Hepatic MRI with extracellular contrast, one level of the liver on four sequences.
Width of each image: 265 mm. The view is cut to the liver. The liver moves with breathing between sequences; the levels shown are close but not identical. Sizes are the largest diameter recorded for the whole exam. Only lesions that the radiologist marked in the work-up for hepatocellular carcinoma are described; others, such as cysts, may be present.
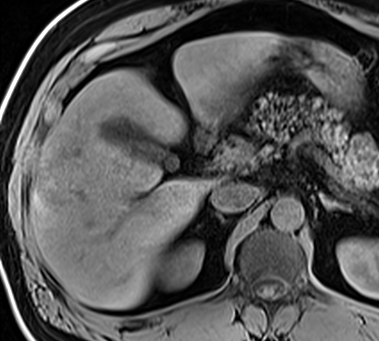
Image 1: Unenhanced T1 fat-sat.
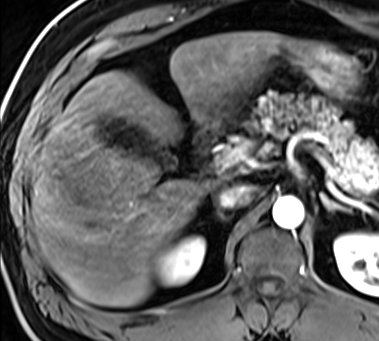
Image 2: Fat-suppressed T1, arterial phase.
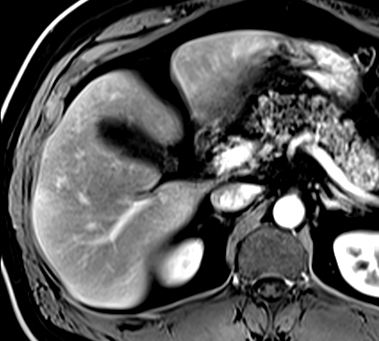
Image 3: T1 fat-sat after contrast, portal venous phase.
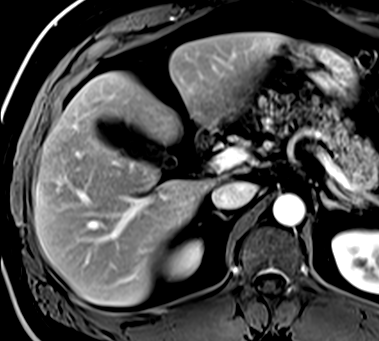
Image 4: Delayed phase T1 with fat suppression.
This patient had no HCC. Chronic liver disease without cirrhosis.